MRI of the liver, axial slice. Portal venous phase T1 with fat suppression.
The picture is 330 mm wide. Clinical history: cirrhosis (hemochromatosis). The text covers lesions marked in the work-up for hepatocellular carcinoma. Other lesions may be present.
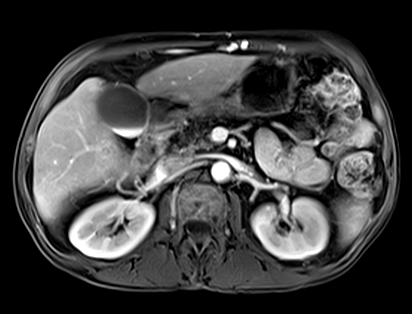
This image shows a lesion of 1.5 cm in segment 5. It does not wash out in the portal venous phase and shows no capsule.
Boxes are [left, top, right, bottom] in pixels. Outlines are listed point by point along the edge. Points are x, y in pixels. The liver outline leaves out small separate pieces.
Bounding box of the lesion: [101, 141, 110, 157].
The liver's border passes through 92,77 99,77 101,80 101,120 104,125 128,147 131,153 129,171 126,177 120,181 115,183 99,183 81,192 68,208 58,230 55,232 49,232 44,221 43,209 34,192 34,181 32,179 32,149 34,147 34,135 44,116 55,105 55,103 69,89 80,81 85,81. A separate part of the liver in this plane: 181,56 252,56 252,61 245,70 243,70 227,85 205,98 156,97 154,95 144,94 141,91 139,83 141,78 147,72 152,72 173,63.